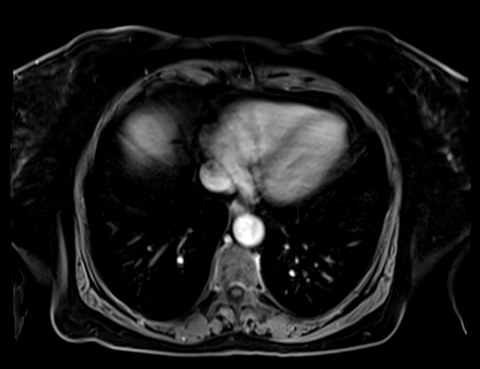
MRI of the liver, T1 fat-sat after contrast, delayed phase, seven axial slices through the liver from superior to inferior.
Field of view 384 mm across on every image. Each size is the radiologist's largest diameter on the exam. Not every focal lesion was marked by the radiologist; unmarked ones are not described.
Image 1
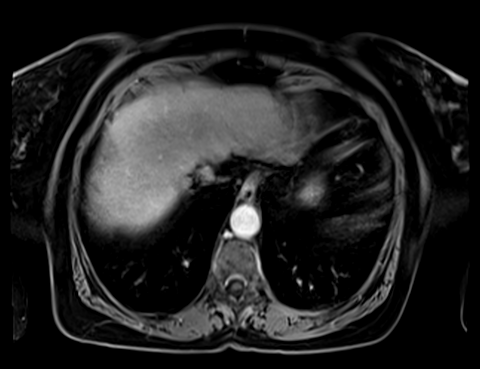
Image 2
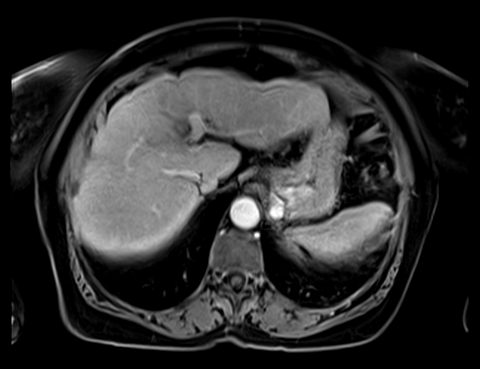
Image 3
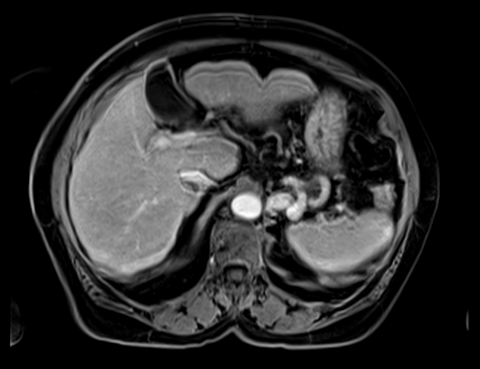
Image 4
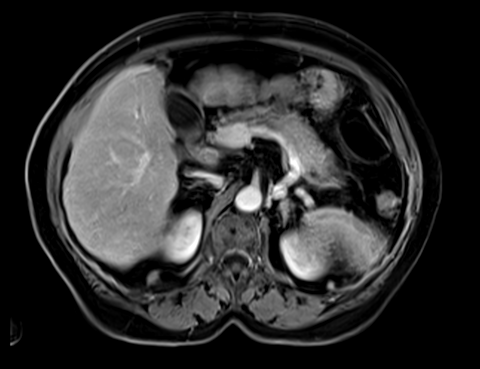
Image 5
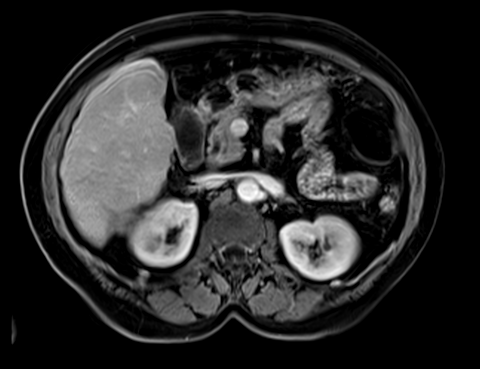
Image 6
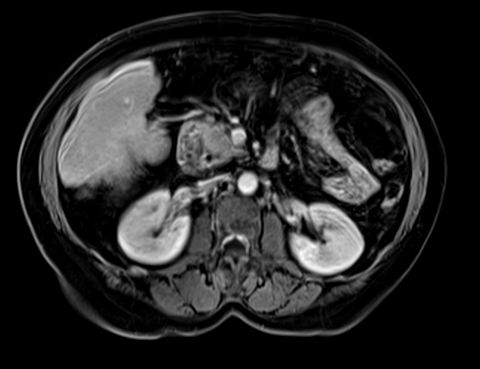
Image 7
Conclusion: This patient had no HCC. The liver is cirrhotic.